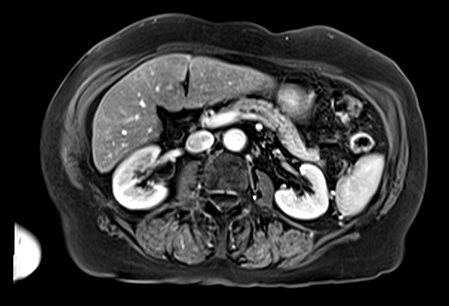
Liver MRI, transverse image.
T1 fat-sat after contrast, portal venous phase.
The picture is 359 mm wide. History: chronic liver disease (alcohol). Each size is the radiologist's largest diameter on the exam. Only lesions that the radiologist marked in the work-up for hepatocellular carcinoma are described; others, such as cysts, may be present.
There is a 1.4 cm segment IV lesion. It is brighter than the liver in the portal venous phase. An enhancing capsule in the portal venous phase was recorded for this lesion. Washout in the portal venous phase was recorded for this lesion but is not obvious on this image.
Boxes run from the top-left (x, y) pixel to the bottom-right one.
Bounding box of the lesion: (175, 66) to (184, 80). With all sequences, the radiologist's category is LR-5, definitely HCC. Biopsy showed well differentiated hepatocellular carcinoma.